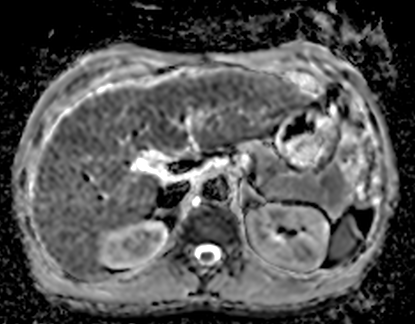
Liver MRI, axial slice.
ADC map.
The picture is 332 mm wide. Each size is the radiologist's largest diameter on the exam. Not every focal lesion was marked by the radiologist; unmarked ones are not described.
A 2.2 cm observation in segment 5 is seen. It has a lower ADC than the liver. It is cut away from its widest part here.
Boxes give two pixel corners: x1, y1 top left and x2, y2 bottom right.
The observation lies within x1=72 y1=131 x2=85 y2=143. Reading of the full exam: LI-RADS LR-5. Biopsy showed poorly differentiated hepatocellular carcinoma.